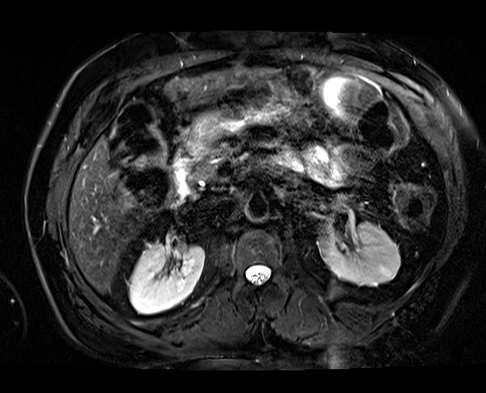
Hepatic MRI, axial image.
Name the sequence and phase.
T2 fat-sat.
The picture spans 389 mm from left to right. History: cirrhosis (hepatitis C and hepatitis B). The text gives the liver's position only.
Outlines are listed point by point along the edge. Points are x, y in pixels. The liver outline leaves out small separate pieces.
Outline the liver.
The liver's border passes through (102, 139) (105, 141) (107, 164) (126, 195) (126, 204) (119, 218) (118, 229) (116, 232) (118, 235) (119, 248) (118, 263) (113, 272) (111, 281) (103, 289) (97, 287) (89, 279) (82, 268) (81, 261) (73, 244) (71, 230) (74, 199) (78, 191) (81, 169) (87, 156). Another part of it: (251, 69) (267, 70) (264, 73) (254, 75) (226, 86) (216, 93) (189, 105) (182, 105) (178, 103) (168, 91) (168, 87) (177, 81) (210, 79) (214, 76).